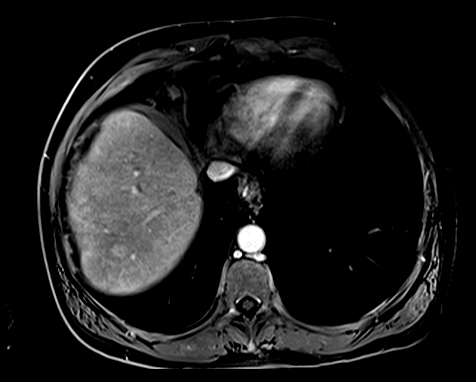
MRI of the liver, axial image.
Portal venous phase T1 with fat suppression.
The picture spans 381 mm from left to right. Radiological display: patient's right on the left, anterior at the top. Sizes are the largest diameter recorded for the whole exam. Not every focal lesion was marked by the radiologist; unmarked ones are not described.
Findings: There is a 13 mm lesion in segment 7. It stays brighter than the liver in the portal venous phase (no washout) and has no enhancing capsule.
Impression: With all sequences, the radiologist's category is LI-RADS LR-2. Final label: hemangioma.